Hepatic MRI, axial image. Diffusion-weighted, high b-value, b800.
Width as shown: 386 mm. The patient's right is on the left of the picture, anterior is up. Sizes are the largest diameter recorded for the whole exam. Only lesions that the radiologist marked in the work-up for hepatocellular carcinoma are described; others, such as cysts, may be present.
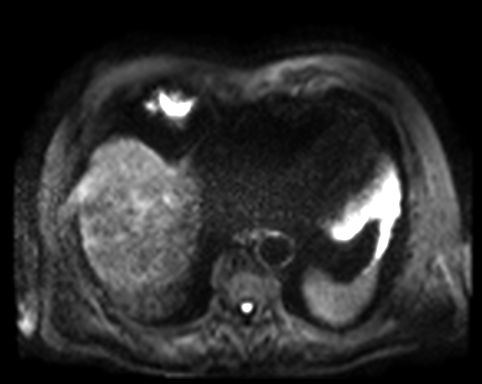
- Impression: No hepatocellular carcinoma was diagnosed in this patient. Background: cirrhosis.